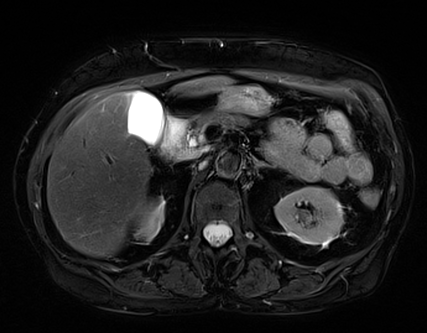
Hepatic MRI, axial slice.
T2 fat-sat.
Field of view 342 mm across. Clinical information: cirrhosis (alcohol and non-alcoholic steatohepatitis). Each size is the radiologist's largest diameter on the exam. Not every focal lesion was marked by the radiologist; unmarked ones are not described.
- Impression: This patient had no HCC.